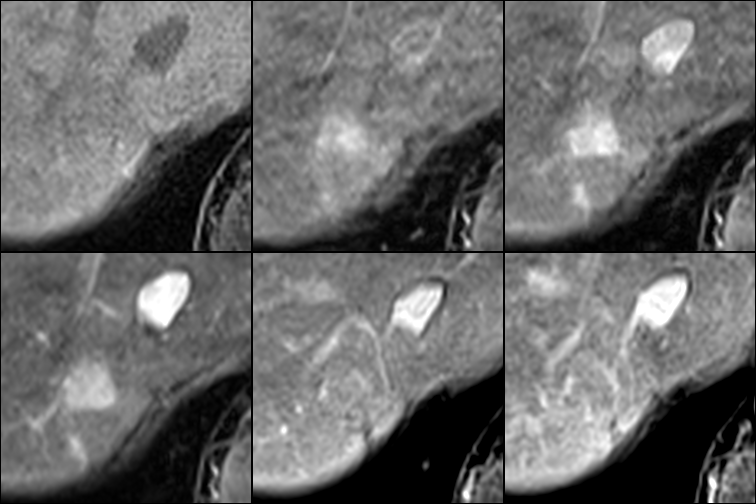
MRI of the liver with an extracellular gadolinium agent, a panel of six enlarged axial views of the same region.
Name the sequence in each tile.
Tiles from left to right. Upper row: pre-contrast T1; first of three arterial acquisitions; arterial phase, second of three in one breath-hold. Lower row: arterial phase, third of three in one breath-hold; portal venous phase; delayed phase.
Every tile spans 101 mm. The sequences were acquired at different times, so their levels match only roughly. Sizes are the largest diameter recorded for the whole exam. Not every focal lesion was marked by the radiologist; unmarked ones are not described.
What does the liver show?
A 28 mm segment 7 observation is seen. It is hyperenhancing in the arterial phase. It is about isointense to the liver in the portal venous phase and shows no capsule. It shows subtle washout in the delayed phase. It has no correlate on pre-contrast T1.
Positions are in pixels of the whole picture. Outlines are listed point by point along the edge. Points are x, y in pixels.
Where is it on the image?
Outline of the observation on the portal venous phase tile: 338,360 350,364 364,382 360,398 346,412 337,412 322,404 325,376.
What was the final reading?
28 mm observation in segment 7. LR-5, definitely HCC. Tissue diagnosis: well differentiated HCC.